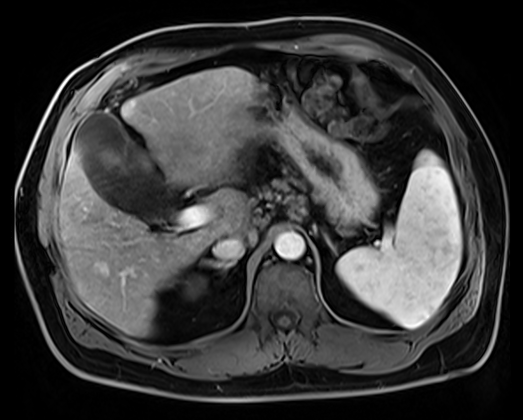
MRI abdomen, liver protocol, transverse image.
Arterial phase T1 with fat suppression.
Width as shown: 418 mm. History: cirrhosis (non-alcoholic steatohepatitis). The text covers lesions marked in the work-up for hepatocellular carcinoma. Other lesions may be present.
Findings: 21 mm lesion in segment 6. It enhances more than the liver in the arterial phase.
Conclusion: With all sequences, the radiologist's category is LR-3 (intermediate probability of malignancy). The radiologist's working diagnosis was a dysplastic nodule.